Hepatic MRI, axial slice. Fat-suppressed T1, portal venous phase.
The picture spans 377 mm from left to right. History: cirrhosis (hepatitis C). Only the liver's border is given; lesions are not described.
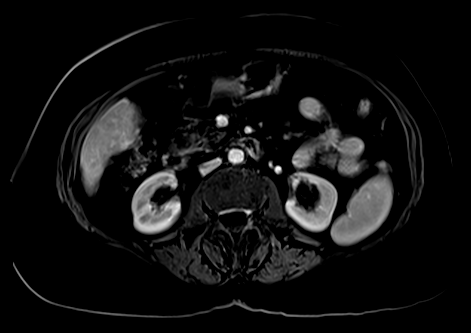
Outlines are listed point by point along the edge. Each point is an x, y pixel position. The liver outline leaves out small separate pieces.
Liver outline: (123, 99) (128, 102) (135, 114) (135, 136) (128, 145) (121, 150) (112, 153) (105, 160) (98, 184) (89, 194) (87, 193) (84, 185) (85, 176) (81, 166) (81, 153) (83, 151) (83, 145) (86, 140) (87, 133) (100, 117).